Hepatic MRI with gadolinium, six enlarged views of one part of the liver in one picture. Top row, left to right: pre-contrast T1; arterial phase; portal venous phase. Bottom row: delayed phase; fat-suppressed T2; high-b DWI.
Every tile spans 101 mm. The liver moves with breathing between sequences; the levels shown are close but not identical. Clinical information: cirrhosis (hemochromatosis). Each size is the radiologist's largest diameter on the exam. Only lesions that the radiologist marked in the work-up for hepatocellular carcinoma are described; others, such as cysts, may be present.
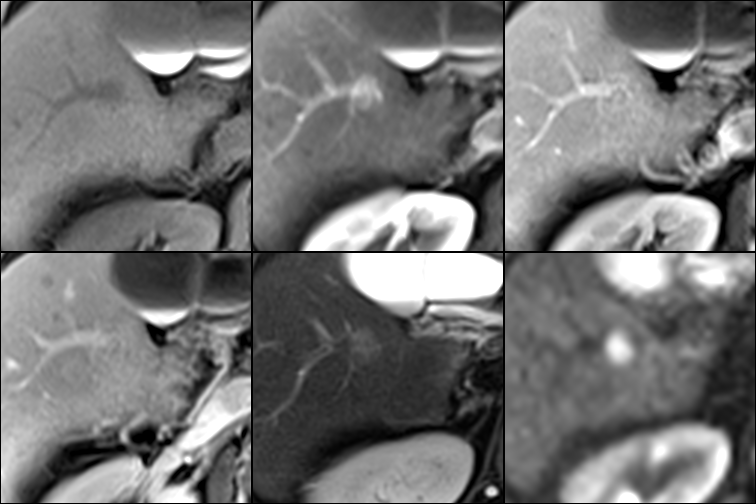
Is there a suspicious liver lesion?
There is a 15 mm segment V observation. It is hypointense on pre-contrast T1. It shows arterial phase hyperenhancement. It does not wash out in the portal venous phase and shows no capsule. It shows no washout in the delayed phase. It is hyperintense on T2. It is brighter than the liver on high b-value diffusion.
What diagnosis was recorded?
15 mm observation in segment V. LR-4 (probably HCC). The major features alone give LR-3; ancillary features allow a step up to LR-4. Biopsy showed moderately differentiated hepatocellular carcinoma.